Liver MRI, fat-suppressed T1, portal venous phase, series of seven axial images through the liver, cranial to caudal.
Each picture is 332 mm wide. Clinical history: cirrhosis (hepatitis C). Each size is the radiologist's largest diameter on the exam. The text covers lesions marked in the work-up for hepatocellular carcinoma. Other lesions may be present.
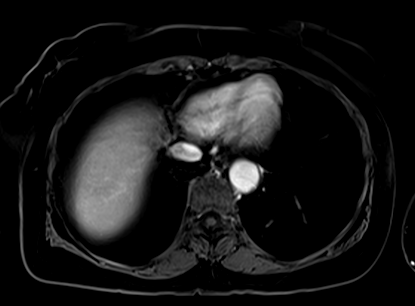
1.
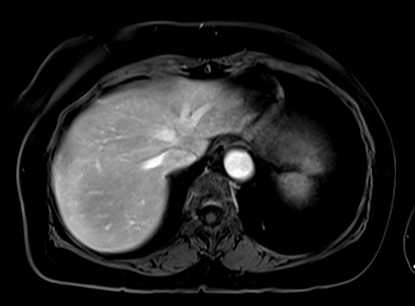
2.
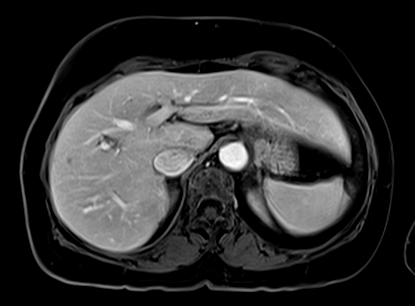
3.
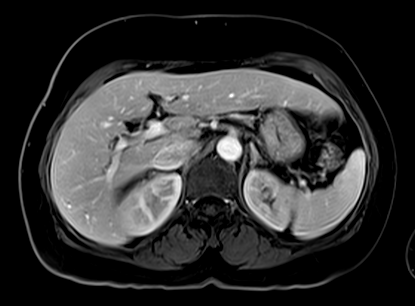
4.
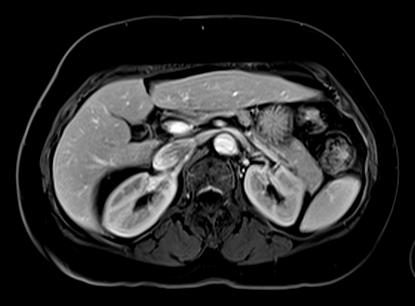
5.
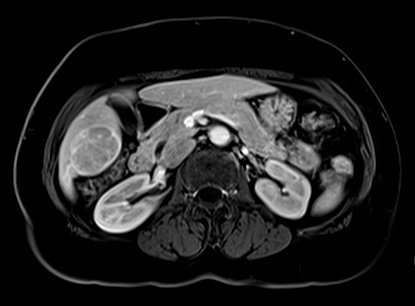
6. A lesion of 4.7 cm in segment 5 is darker than the liver in the portal venous phase (washout) and has an enhancing capsule.
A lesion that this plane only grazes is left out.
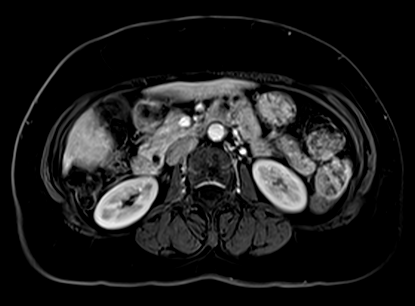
7.
Conclusion: One lesion marked on this exam: lesion of 4.7 cm in segment 5, LR-5, biopsy-proven HCC. Recorded pattern: single tumor; Barcelona criteria: early stage. The radiologist recorded mild cirrhotic distortion.